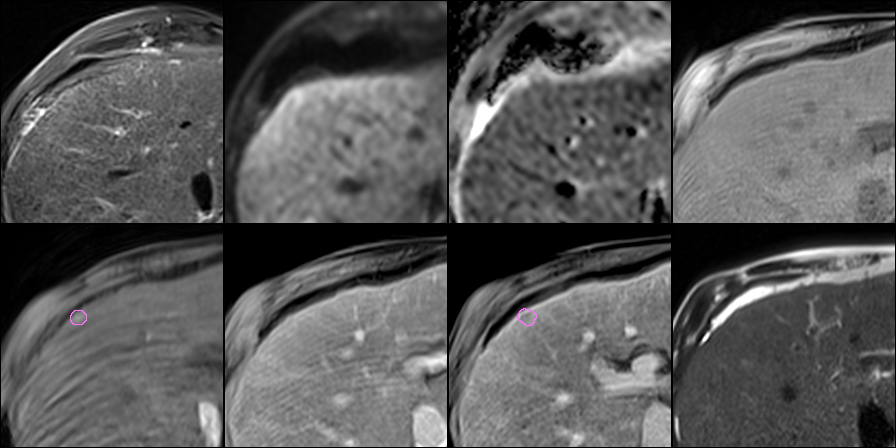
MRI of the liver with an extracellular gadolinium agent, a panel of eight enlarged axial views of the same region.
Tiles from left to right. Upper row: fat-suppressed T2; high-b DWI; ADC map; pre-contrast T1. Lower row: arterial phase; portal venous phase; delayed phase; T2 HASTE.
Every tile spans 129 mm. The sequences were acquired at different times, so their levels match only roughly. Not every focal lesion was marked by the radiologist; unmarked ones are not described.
{"findings": "There is an 11 mm segment 5 lesion. It shows arterial phase hyperenhancement. It is about isointense to the liver in the delayed phase and is bordered by an enhancing capsule. It cannot be told from the liver on T2, on the ADC map, on pre-contrast T1 or in the portal venous phase. The radiologist also recorded washout in the delayed phase, which is at most subtle on these views. These views pass off its widest part.",
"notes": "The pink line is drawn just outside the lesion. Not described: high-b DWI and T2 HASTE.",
"impression": "11 mm segment 5 lesion. Major features: arterial phase hyperenhancement, washout and an enhancing capsule. LR-5 (definitely HCC). HCC by imaging criteria."}